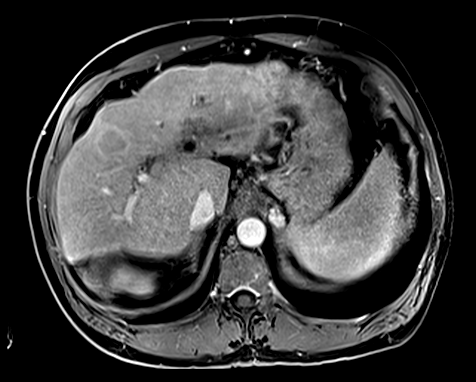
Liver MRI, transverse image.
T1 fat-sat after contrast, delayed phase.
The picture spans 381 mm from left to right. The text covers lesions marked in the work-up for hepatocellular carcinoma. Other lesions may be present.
- Findings: 28 mm lesion in segment VIII. It is about isointense to the liver in the delayed phase and has an enhancing capsule.
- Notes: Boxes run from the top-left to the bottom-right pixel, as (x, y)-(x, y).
- Position: Bounding box of the lesion: (96, 126)-(128, 154).